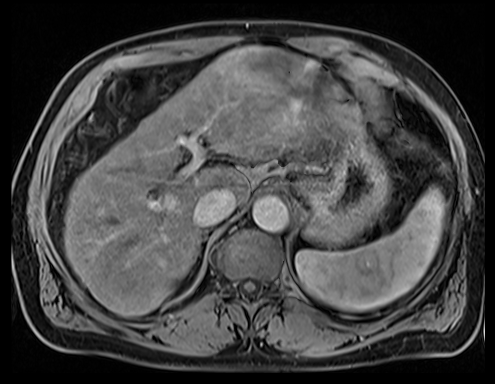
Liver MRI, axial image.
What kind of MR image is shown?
Fat-suppressed T1, arterial phase.
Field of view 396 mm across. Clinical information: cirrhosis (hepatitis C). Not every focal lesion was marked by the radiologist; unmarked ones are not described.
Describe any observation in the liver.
This image shows a 2.1 cm segment VI observation. It shows arterial phase hyperenhancement.
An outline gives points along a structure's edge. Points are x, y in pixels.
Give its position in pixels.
The outline of the observation runs through (171, 189) (180, 191) (182, 195) (182, 206) (177, 212) (168, 209) (165, 205) (166, 193).